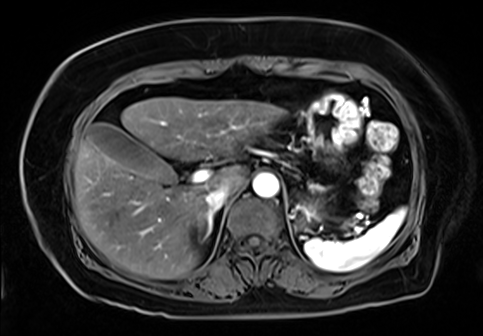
Liver MRI, axial slice.
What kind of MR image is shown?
Fat-suppressed T1, arterial phase.
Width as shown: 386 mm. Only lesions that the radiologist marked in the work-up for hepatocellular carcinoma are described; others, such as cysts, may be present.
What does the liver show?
No HCC was found on this exam. No cirrhosis was recorded.
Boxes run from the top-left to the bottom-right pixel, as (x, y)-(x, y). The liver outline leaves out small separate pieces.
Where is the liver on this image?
The liver lies within (122, 99)-(285, 161).